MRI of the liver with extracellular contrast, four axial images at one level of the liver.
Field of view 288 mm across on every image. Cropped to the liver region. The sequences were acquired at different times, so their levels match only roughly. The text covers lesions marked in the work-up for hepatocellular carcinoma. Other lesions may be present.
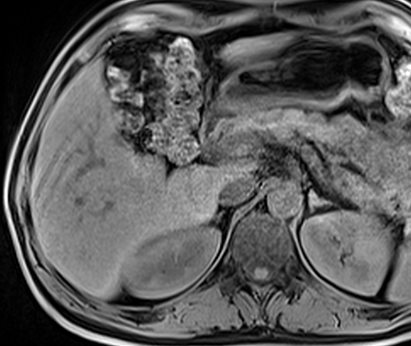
Image 1: Unenhanced T1 fat-sat.
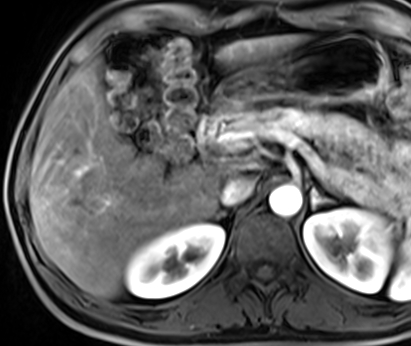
Image 2: Fat-suppressed T1, arterial phase.
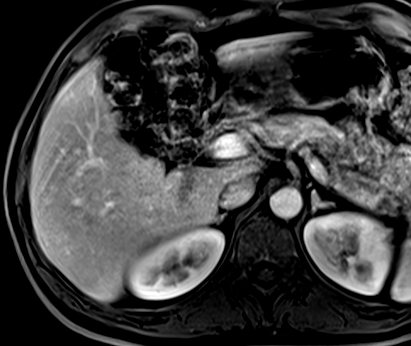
Image 3: Fat-suppressed T1, portal venous phase.
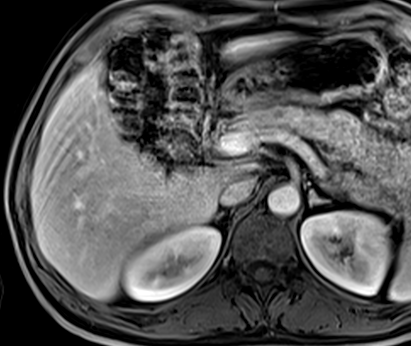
Image 4: T1 fat-sat after contrast, delayed phase.
Summary: No HCC was found on this exam. The liver is cirrhotic.